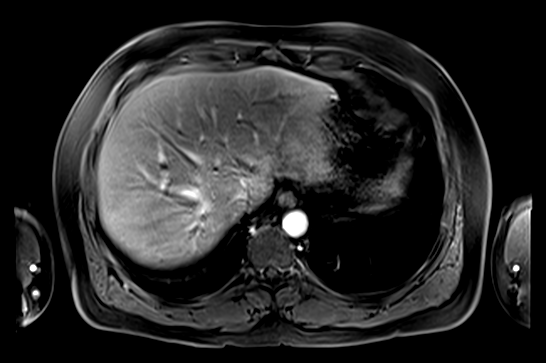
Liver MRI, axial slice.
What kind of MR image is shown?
T1 fat-sat after contrast, portal venous phase.
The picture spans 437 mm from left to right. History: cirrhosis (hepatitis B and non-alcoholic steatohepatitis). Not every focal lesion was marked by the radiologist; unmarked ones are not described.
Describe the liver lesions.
This patient had no HCC.